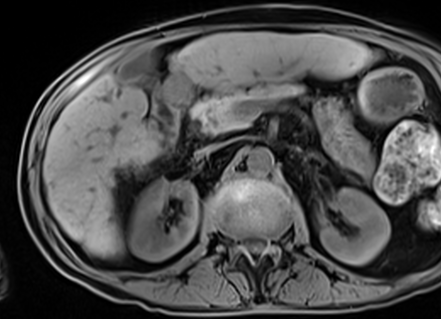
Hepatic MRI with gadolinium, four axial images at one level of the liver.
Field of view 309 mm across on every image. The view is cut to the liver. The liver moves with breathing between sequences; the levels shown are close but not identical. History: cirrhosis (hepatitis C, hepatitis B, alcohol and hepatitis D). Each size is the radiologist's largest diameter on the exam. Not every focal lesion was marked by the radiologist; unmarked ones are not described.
Image 1: Pre-contrast T1 with fat suppression. A nodule of 12 mm in segment 3 is hypointense on pre-contrast T1.
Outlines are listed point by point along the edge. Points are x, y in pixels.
The outline of the 12 mm nodule in segment 3 runs through (183, 55) (186, 55) (188, 59) (188, 66) (186, 68) (181, 68) (179, 62).
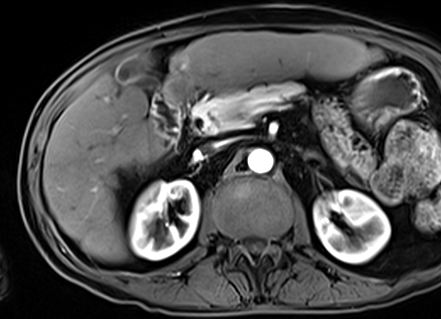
Image 2: Fat-suppressed T1, arterial phase. The 12 mm nodule in segment 3 shows arterial phase hyperenhancement. The outline of the 12 mm nodule in segment 3 runs through (183, 55) (186, 55) (188, 59) (188, 66) (186, 68) (181, 68) (179, 62).
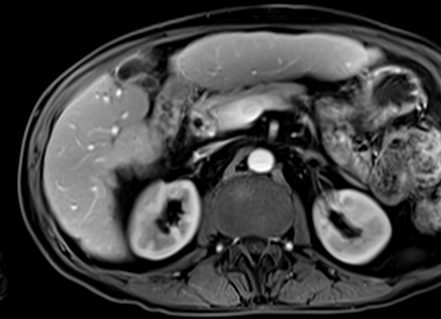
Image 3: Portal venous phase T1 with fat suppression. The 12 mm nodule in segment 3 is not visible in the portal venous phase.
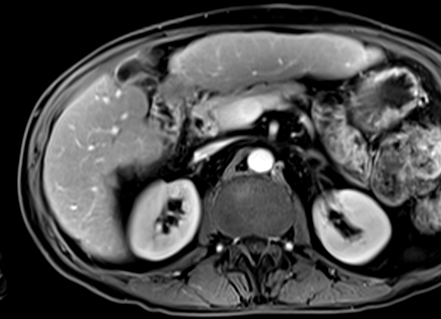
Image 4: T1 fat-sat after contrast, delayed phase. The 12 mm nodule in segment 3 has no correlate in the delayed phase.
IMPRESSION: 12 mm segment 3 nodule. Major features: arterial phase hyperenhancement. LR-4 (probably HCC). The major features alone give LR-3; ancillary features allow a step up to LR-4. The radiologist's working diagnosis was a dysplastic nodule. A further nodule of 26 mm in segment 3 is also in view (LR-5, biopsy-proven HCC).